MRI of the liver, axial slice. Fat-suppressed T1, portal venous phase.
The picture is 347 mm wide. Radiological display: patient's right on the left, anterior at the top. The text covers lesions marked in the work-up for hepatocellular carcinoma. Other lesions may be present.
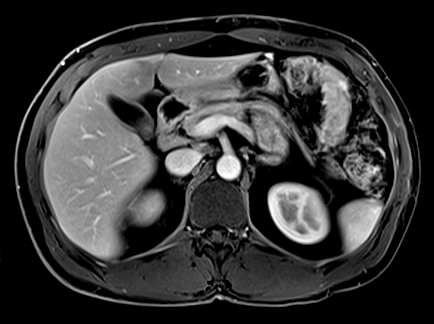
Conclusion: This patient had no HCC. No cirrhosis was recorded.
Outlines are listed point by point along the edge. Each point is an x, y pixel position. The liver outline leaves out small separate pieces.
The outline of the liver runs through (157, 56) (177, 56) (194, 60) (237, 59) (239, 57) (246, 56) (251, 56) (251, 58) (229, 74) (202, 82) (173, 85) (166, 83) (161, 78) (160, 74) (157, 71) (154, 71) (151, 75) (150, 83) (138, 95) (123, 95) (112, 90) (105, 94) (105, 106) (111, 120) (121, 130) (134, 138) (148, 152) (151, 158) (151, 169) (145, 180) (122, 201) (117, 212) (119, 250) (113, 255) (98, 254) (93, 249) (83, 245) (63, 225) (54, 205) (47, 182) (47, 159) (62, 115) (77, 93) (93, 75) (106, 68) (111, 68) (122, 63) (136, 62) (138, 60).